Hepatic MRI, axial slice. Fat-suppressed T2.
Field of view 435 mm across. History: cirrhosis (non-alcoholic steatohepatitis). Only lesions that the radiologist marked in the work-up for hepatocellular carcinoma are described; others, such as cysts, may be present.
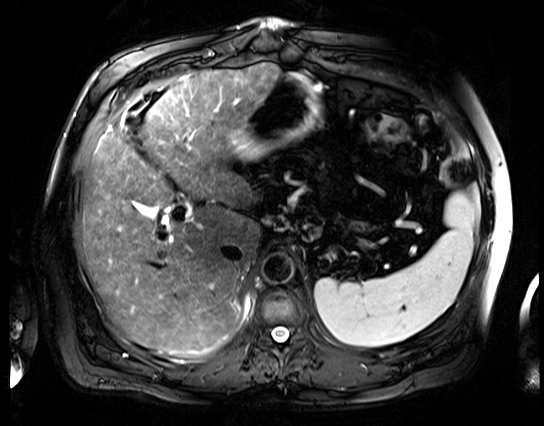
Impression: This patient had no HCC.